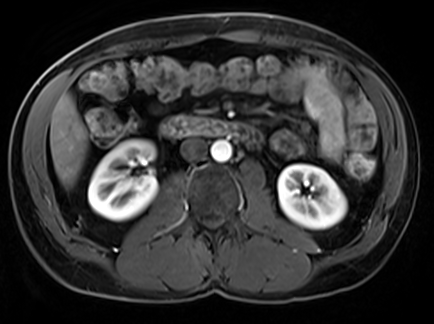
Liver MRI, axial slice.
Arterial phase T1 with fat suppression.
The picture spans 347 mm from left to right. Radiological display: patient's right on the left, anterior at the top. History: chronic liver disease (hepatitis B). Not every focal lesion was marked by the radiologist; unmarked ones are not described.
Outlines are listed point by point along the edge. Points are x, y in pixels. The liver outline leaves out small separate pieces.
The liver's border passes through (68, 93) (74, 102) (77, 115) (86, 131) (86, 149) (78, 174) (73, 184) (67, 189) (64, 187) (55, 167) (53, 130) (54, 113) (59, 102).